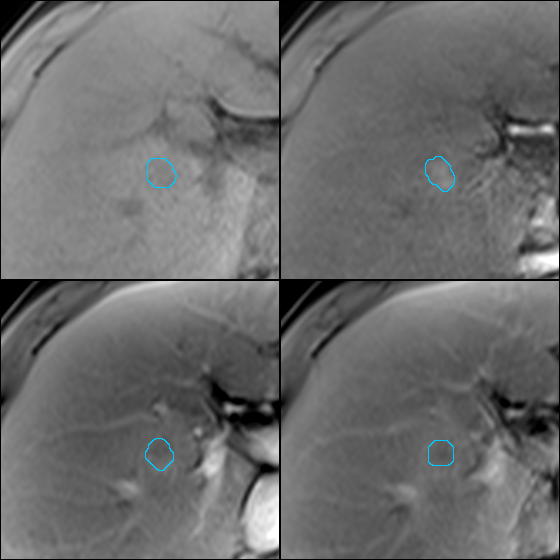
MRI abdomen, liver protocol with an extracellular gadolinium agent, four enlarged views of one part of the liver in one picture.
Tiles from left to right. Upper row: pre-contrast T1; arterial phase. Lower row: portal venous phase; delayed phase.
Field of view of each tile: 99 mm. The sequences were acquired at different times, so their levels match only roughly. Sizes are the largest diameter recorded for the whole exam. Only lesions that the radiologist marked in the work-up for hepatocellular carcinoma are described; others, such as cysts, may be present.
There is a 14 mm nodule in segment V. It is about isointense to the liver on pre-contrast T1. It shows arterial phase hyperenhancement. It is partly darker than the liver in the portal venous phase (subtle washout). It shows washout in the delayed phase. These views pass off its widest part.
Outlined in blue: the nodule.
LI-RADS LR-5. HCC by imaging criteria.